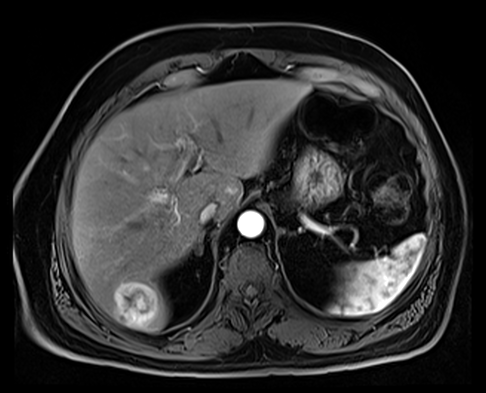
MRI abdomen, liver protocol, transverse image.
T1 fat-sat after contrast, arterial phase.
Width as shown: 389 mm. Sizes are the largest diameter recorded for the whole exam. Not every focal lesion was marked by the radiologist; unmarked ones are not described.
Lesion of 50 mm in segments 6 and 7. It shows arterial phase hyperenhancement. A 14 mm segment 1 lesion is seen. It enhances more than the liver in the arterial phase. Whole exam. The lesion in segments 6 and 7: LR-5, HCC by imaging. The lesion in segment 1: LR-5, HCC by imaging.